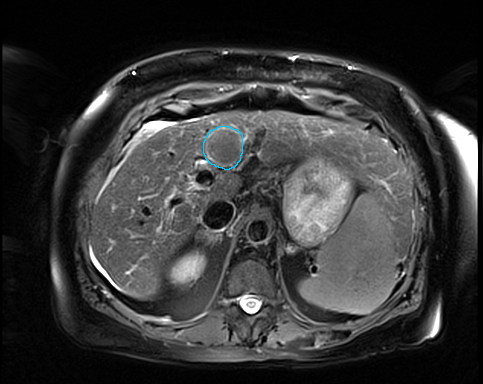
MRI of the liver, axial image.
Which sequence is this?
T2 fat-sat.
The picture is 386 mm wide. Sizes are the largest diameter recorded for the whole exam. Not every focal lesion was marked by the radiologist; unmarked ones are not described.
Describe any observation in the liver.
This image shows an observation of 44 mm in segment 4. It is visible on T2. It is cut away from its widest part here.
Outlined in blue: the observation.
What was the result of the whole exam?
On the whole exam it was read as LR-5 (definitely HCC). HCC by imaging criteria.